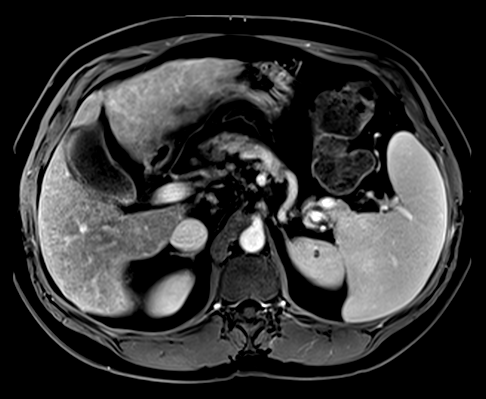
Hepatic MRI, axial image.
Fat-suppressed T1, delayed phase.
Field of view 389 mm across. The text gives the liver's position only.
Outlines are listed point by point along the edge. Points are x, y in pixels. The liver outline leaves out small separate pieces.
The outline of the liver runs through 198,58 241,58 245,61 246,82 240,88 215,101 164,152 154,156 145,164 140,164 120,146 112,127 111,113 106,102 93,122 81,128 65,142 64,172 67,178 75,185 111,202 125,217 162,217 184,214 177,236 167,247 150,257 138,257 135,260 132,267 132,282 137,287 140,295 132,315 122,321 89,321 78,315 71,305 53,290 41,272 37,253 37,191 40,187 41,178 50,166 57,142 71,114 83,102 143,73 161,70 171,65.